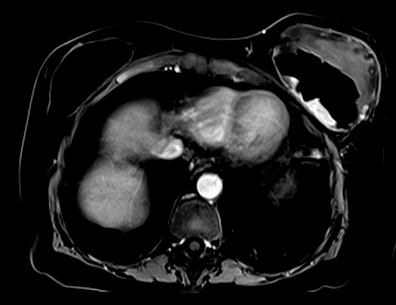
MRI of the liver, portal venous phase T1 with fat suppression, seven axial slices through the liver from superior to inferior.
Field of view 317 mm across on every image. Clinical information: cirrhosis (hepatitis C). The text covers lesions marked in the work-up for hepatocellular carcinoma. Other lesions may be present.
Image 1
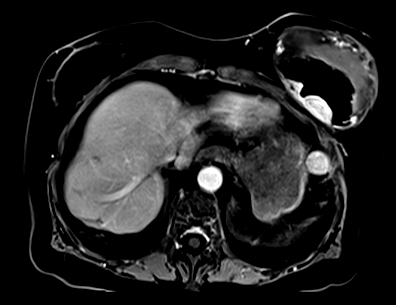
Image 2
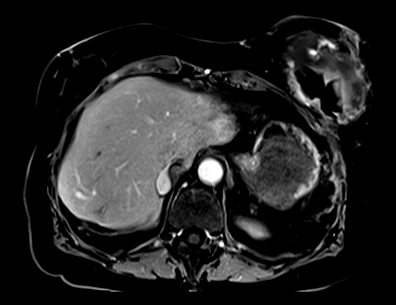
Image 3
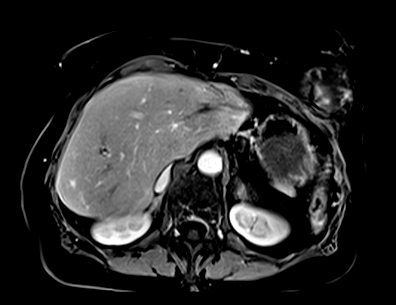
Image 4
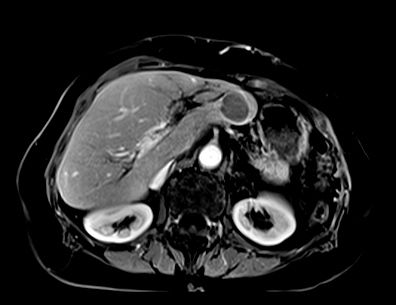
Image 5: A 32 mm observation in the liver shows washout in the portal venous phase and has an enhancing capsule.
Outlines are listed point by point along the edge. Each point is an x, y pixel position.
Outline of the observation: 235,90 243,90 249,93 256,103 256,111 254,114 248,120 241,123 232,122 220,113 221,98 227,93 233,92.
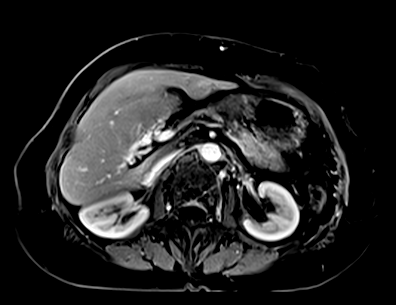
Image 6
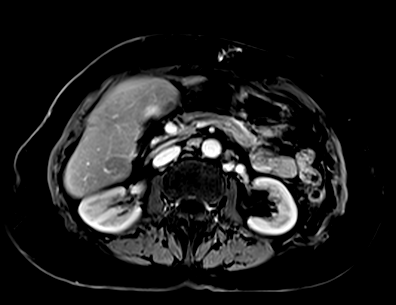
Image 7
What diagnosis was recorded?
One lesion marked on this exam: observation of 32 mm in the liver, LR-5, biopsy-proven HCC. Single tumor, early stage by the Barcelona criteria. Background liver as recorded for the exam: mild cirrhotic distortion.